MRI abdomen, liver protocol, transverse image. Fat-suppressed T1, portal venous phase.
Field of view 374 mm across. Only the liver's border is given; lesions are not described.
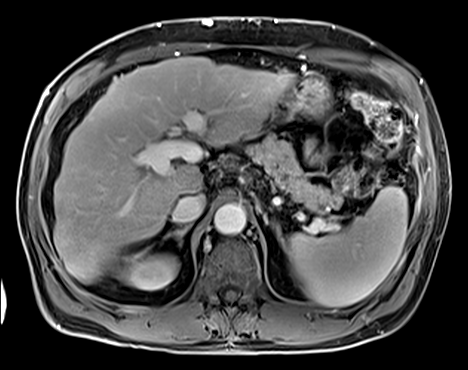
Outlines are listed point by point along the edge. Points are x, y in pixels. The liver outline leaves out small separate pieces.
The liver's border passes through 178,60 204,60 218,69 231,66 255,74 292,78 292,80 277,90 270,98 263,117 254,126 241,131 231,141 215,142 207,139 206,135 209,132 207,114 200,107 190,107 167,125 159,135 133,150 129,158 136,167 147,170 161,180 166,179 178,170 192,169 199,178 199,187 196,190 182,190 172,200 159,228 151,233 117,242 99,270 92,276 80,279 68,267 56,242 56,234 59,228 57,186 65,170 68,146 86,125 102,99 117,84 148,69.